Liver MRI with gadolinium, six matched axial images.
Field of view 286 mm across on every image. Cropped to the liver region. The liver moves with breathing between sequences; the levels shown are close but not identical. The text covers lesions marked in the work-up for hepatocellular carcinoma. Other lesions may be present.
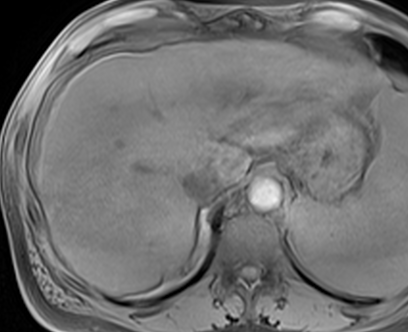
Image 1 of 6: Pre-contrast T1 with fat suppression. The 18 mm lesion in segment VII cannot be told from the liver on pre-contrast T1.
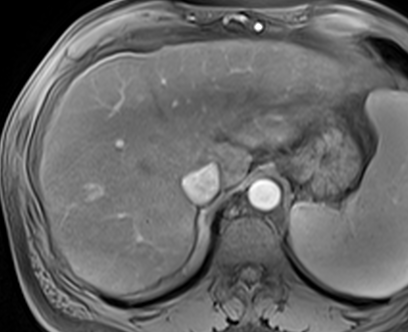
Image 2 of 6: T1 fat-sat after contrast, arterial phase. The lesion in segment VII shows arterial phase hyperenhancement.
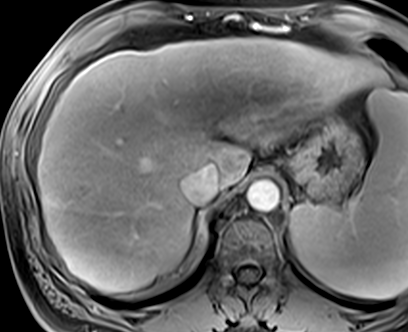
Image 3 of 6: T1 fat-sat after contrast, portal venous phase. The lesion in segment VII is partly darker than the liver in the portal venous phase (subtle washout).
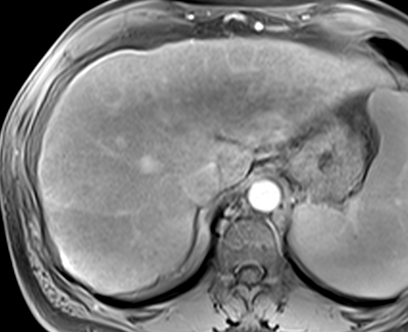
Image 4 of 6: Fat-suppressed T1, delayed phase. The lesion in segment VII is partly darker than the liver in the delayed phase (subtle washout).
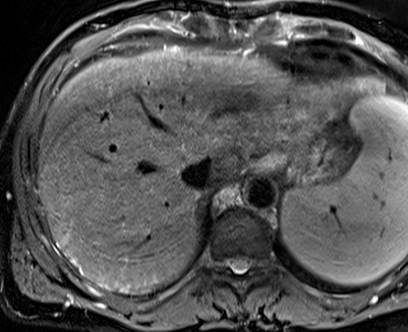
Image 5 of 6: T2 fat-sat. The lesion in segment VII is not visible on T2.
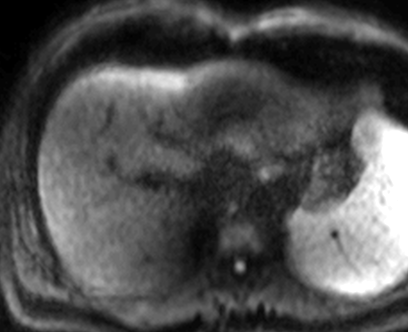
Image 6 of 6: DWI at high b-value, b600. The lesion in segment VII cannot be told from the liver on high b-value diffusion.
Description: An enhancing capsule was recorded for this lesion.
Summary: 18 mm lesion in segment VII. LI-RADS category LR-5 (definitely HCC). HCC by imaging criteria. Another marked finding is a 12 mm segment IV lesion (LR-5, HCC by imaging).